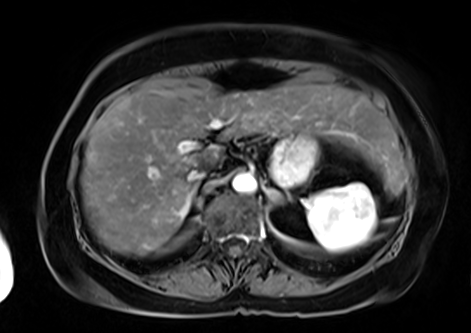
Hepatic MRI, axial slice.
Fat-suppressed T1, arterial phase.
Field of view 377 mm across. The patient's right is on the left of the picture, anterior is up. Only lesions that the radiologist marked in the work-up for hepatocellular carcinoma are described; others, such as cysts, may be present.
FINDINGS: An observation of 16 mm in segment VIII is seen. It enhances more than the liver in the arterial phase.
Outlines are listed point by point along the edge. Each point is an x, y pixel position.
The outline of the observation runs through 148,166 157,168 159,170 160,176 156,179 149,178.